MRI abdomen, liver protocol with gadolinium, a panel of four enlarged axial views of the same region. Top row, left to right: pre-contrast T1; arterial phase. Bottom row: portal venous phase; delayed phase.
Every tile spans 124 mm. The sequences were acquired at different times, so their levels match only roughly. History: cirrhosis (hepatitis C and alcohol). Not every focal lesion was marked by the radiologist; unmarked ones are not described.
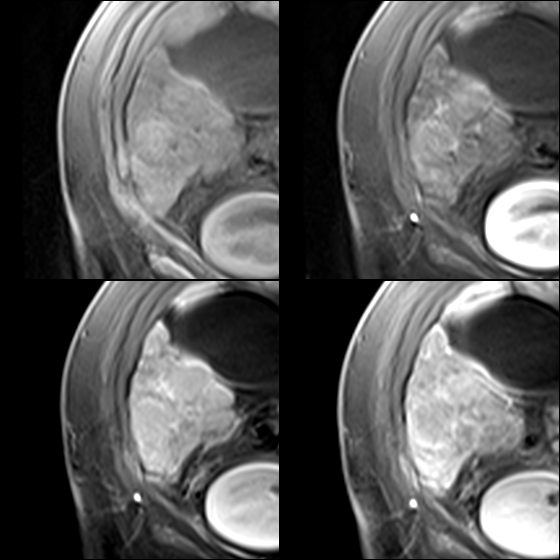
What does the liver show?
There is a 21 mm observation in segment VI. It has high signal on pre-contrast T1. It is brighter than the liver in the arterial phase. It is partly darker than the liver in the delayed phase (subtle washout). It has no correlate in the portal venous phase.
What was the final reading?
21 mm segment VI observation. Major LI-RADS features recorded: arterial phase hyperenhancement and washout. LR-5 (definitely HCC). HCC by imaging criteria.